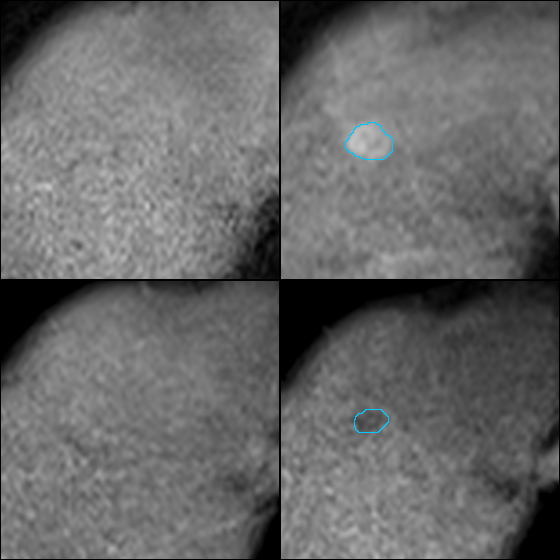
MRI of the liver with gadolinium, a panel of four enlarged axial views of the same region.
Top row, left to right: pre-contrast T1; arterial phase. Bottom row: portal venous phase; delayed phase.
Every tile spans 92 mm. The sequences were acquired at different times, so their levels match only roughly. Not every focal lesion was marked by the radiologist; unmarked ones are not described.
Reading: A 14 mm segment 8 lesion is seen. It shows arterial phase hyperenhancement. It washes out in the delayed phase. It cannot be told from the liver on pre-contrast T1 or in the portal venous phase.
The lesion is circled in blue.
IMPRESSION: 14 mm lesion in segment 8. Major features: arterial phase hyperenhancement and washout. LI-RADS category LR-4 (probably HCC). The major features alone would give LR-5; the radiologist chose one step lower. Recorded as a presumed dysplastic nodule; not diagnosed as HCC.